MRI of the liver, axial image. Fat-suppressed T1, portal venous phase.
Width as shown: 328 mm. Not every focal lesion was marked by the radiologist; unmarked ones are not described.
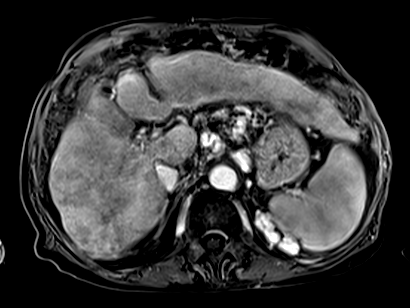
13 mm segment 7 nodule. It remains hyperintense to the liver in the portal venous phase without washout and has no enhancing capsule. This slice passes off its center.
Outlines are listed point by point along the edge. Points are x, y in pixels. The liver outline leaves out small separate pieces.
On the whole exam it was read as LI-RADS category LR-5 (definitely HCC). Biopsy showed moderately differentiated hepatocellular carcinoma.
The outline of the liver runs through 179,53 207,53 232,63 265,66 289,75 310,93 328,101 344,124 358,135 358,140 326,135 314,123 298,120 291,111 274,107 266,100 249,98 173,107 159,120 132,119 132,129 126,136 132,144 154,144 181,124 190,126 196,141 193,148 172,165 154,159 154,170 165,201 144,234 131,246 114,254 88,252 71,235 51,191 51,167 66,129 95,93 103,93 116,102 121,77 128,72 144,79 149,96 158,101 162,99 164,90 146,66 158,56 169,58.